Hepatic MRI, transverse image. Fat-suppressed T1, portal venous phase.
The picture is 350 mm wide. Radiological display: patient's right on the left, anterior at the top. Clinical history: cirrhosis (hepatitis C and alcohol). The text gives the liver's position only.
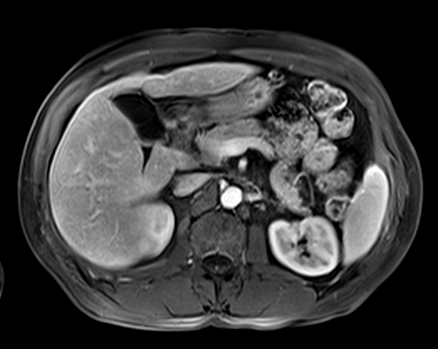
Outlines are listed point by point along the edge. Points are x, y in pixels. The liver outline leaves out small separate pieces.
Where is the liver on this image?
Liver outline: 220,64 242,65 244,67 252,67 255,69 229,86 217,90 195,90 188,93 155,93 146,88 131,88 128,90 119,90 108,98 121,119 131,127 138,151 141,177 146,175 158,146 176,154 187,156 195,163 195,165 175,165 156,187 153,187 130,200 130,207 133,210 143,208 148,213 143,222 142,233 140,235 140,254 137,257 131,261 116,264 104,263 84,254 67,237 52,204 52,170 57,160 59,149 84,102 92,94 128,77 168,77 177,70 188,69 190,67 210,67 212,65.